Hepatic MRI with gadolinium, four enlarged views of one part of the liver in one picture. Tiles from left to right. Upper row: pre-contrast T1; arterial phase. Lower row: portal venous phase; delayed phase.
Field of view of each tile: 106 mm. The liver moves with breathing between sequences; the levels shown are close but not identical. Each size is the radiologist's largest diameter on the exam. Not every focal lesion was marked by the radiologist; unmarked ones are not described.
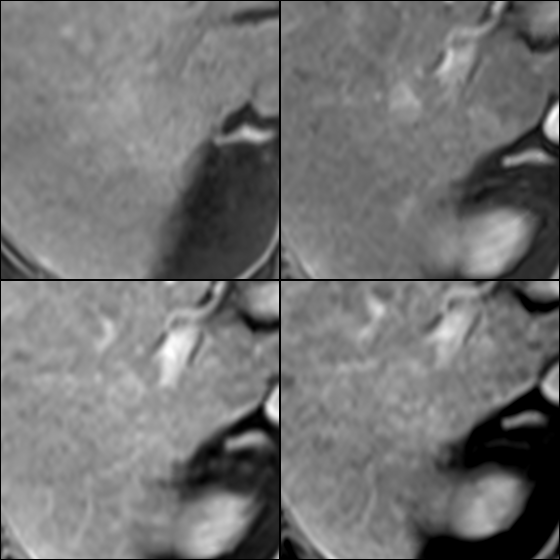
- Findings: There is a 1.7 cm segment 6 lesion. It is brighter than the liver on pre-contrast T1. It enhances more than the liver in the arterial phase. It is about isointense to the liver in the portal venous phase. It is about isointense to the liver in the delayed phase and is bordered by an enhancing capsule. Washout was recorded for this lesion and is subtle at most on these views.
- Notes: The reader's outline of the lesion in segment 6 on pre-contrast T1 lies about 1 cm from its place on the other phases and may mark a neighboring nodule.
- Impression: 1.7 cm segment 6 lesion. Major LI-RADS features recorded: arterial phase hyperenhancement, washout and an enhancing capsule. LR-5 (definitely HCC). Diagnosed as hepatocellular carcinoma on imaging.